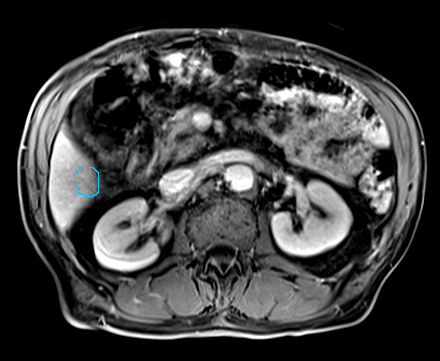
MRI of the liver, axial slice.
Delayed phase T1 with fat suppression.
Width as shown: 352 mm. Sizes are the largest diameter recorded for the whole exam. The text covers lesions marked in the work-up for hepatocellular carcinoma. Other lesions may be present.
This image shows a 3.0 cm mass in segment V. It shows washout in the delayed phase and shows no capsule. It is cut away from its widest part here.
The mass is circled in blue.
With all sequences, the radiologist's category is LI-RADS category LR-5 (definitely HCC). Diagnosed as hepatocellular carcinoma on imaging.